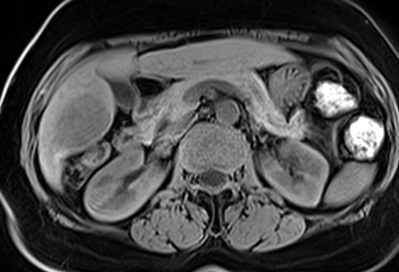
MRI of the liver with extracellular contrast, seven axial images at one level of the liver.
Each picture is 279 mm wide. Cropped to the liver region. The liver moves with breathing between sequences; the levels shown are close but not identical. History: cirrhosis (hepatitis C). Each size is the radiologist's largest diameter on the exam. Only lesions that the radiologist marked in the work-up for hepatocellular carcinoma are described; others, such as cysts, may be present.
Image 1 of 7: Pre-contrast T1 with fat suppression. A 47 mm lesion in segment 5 is darker than the liver on pre-contrast T1.
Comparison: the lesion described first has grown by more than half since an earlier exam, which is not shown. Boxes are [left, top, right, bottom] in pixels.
The lesion lies within [54, 96, 110, 148].
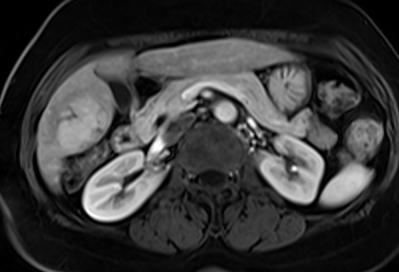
Image 2 of 7: Arterial phase T1 with fat suppression. The lesion shows arterial phase hyperenhancement. Bounding box of the lesion: [57, 99, 108, 152].
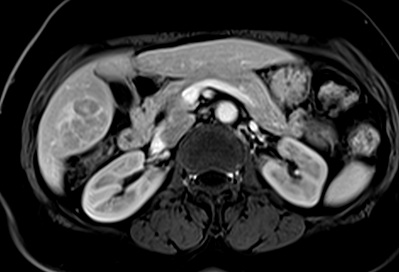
Image 3 of 7: T1 fat-sat after contrast, portal venous phase. The lesion is darker than the liver in the portal venous phase (washout) and is bordered by an enhancing capsule. Bounding box of the lesion: [55, 98, 107, 153].
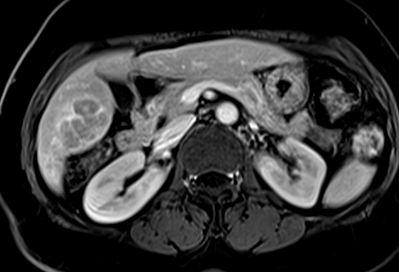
Image 4 of 7: Delayed phase T1 with fat suppression. The lesion shows washout in the delayed phase and is bordered by an enhancing capsule. The lesion lies within [55, 98, 109, 149].
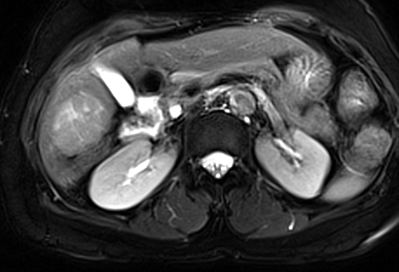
Image 5 of 7: Fat-suppressed T2. The lesion is hyperintense on T2. The lesion lies within [51, 92, 111, 154].
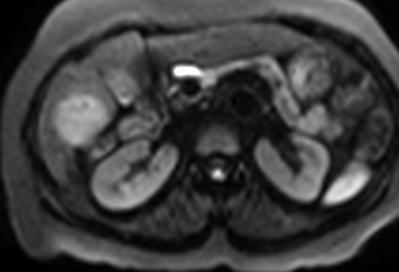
Image 6 of 7: Diffusion-weighted, high b-value (b = 800). The lesion is brighter than the liver on high b-value diffusion. The lesion lies within [58, 103, 110, 151].
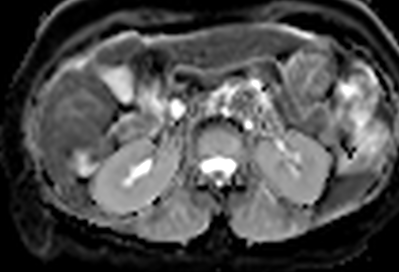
Image 7 of 7: Apparent diffusion coefficient map. The lesion can be seen on the ADC map. Bounding box of the lesion: [55, 91, 110, 135].
- Impression: 47 mm segment 5 lesion. Major LI-RADS features recorded: arterial phase hyperenhancement, washout, an enhancing capsule and threshold growth. Also recorded: mosaic architecture. LR-5, definitely HCC. Biopsy: well differentiated hepatocellular carcinoma.